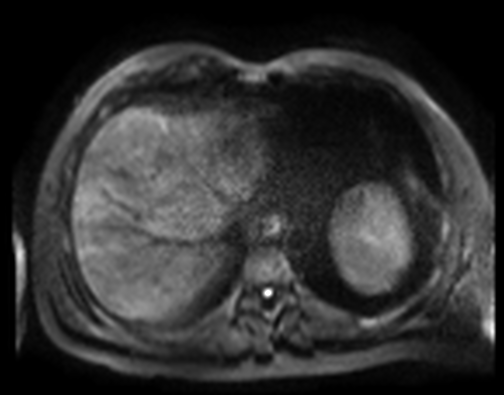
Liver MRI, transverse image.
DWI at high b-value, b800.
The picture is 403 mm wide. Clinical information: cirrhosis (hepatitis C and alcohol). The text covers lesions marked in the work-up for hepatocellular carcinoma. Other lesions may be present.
Summary: No hepatocellular carcinoma was diagnosed in this patient.